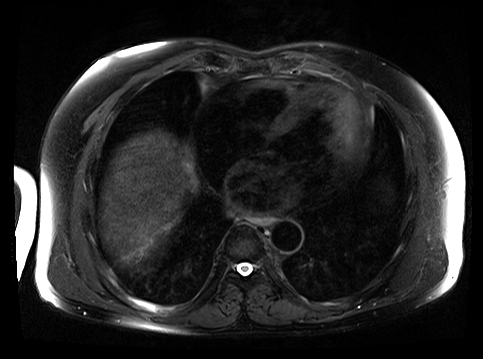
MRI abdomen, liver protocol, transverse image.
T2 fat-sat.
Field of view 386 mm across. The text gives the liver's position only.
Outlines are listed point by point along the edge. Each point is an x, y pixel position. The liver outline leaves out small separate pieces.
The liver's border passes through (147, 134) (169, 135) (184, 146) (191, 159) (192, 186) (180, 202) (167, 237) (157, 252) (143, 264) (129, 265) (116, 262) (112, 259) (103, 238) (105, 185) (110, 168) (118, 155) (128, 145).